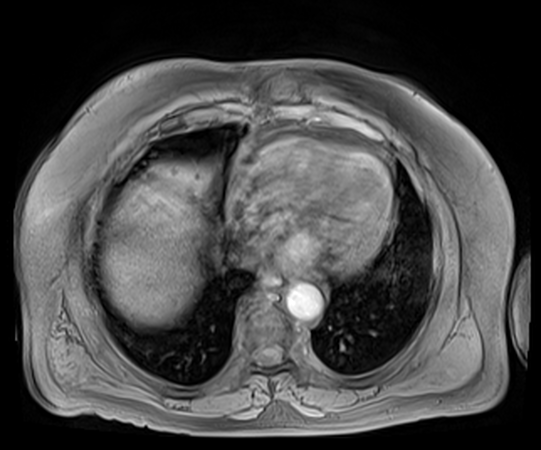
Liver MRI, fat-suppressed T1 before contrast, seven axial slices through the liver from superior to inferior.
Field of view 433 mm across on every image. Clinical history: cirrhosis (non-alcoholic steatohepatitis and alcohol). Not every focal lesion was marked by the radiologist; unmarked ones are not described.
Image 1 of 7
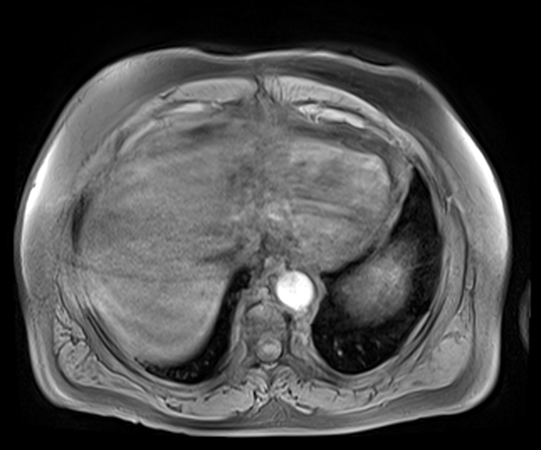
Image 2 of 7
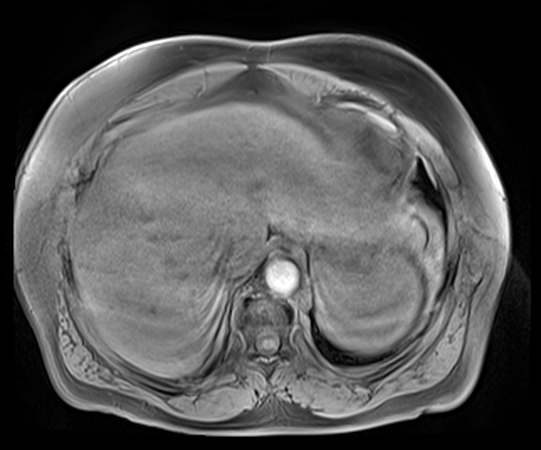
Image 3 of 7
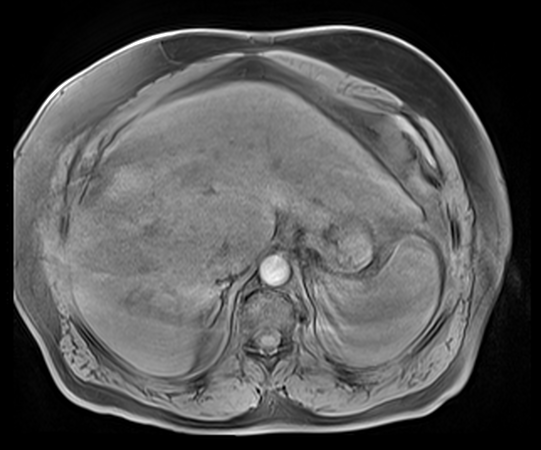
Image 4 of 7
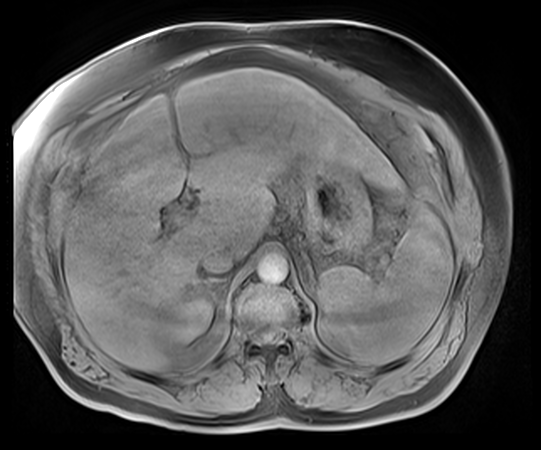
Image 5 of 7
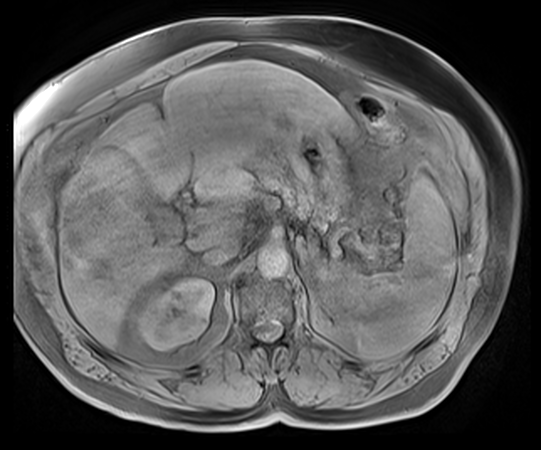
Image 6 of 7
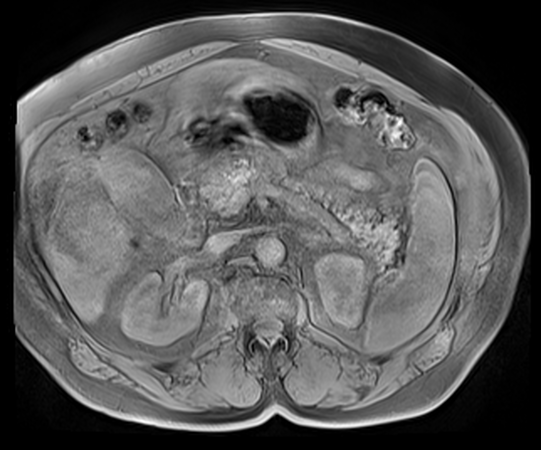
Image 7 of 7
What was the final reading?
No hepatocellular carcinoma was diagnosed in this patient.